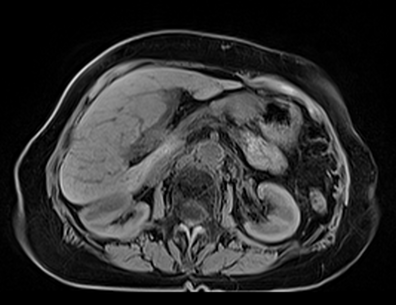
MRI of the liver, transverse image.
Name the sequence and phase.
Fat-suppressed T1 before contrast.
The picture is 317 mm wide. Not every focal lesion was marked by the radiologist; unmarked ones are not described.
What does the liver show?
Observation of 3.2 cm in the liver. It is visible on pre-contrast T1. It is cut away from its widest part here.
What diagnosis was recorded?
With all sequences, the radiologist's category is LR-5 (definitely HCC). Biopsy showed moderately differentiated hepatocellular carcinoma.